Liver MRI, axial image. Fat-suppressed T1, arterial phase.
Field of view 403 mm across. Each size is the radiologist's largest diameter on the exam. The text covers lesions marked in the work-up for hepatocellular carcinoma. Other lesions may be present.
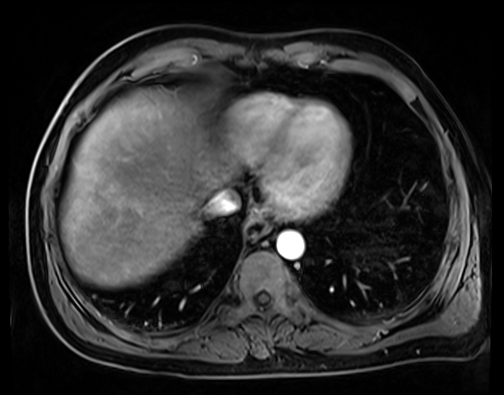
No hepatocellular carcinoma was diagnosed in this patient. Known cirrhosis.